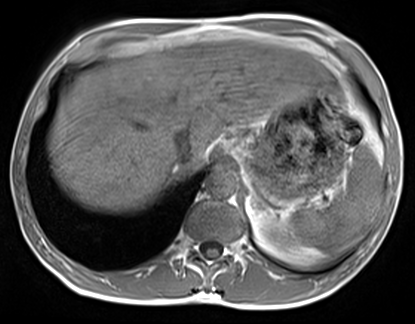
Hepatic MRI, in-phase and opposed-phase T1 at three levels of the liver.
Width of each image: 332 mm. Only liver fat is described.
(1/6) In-phase T1.
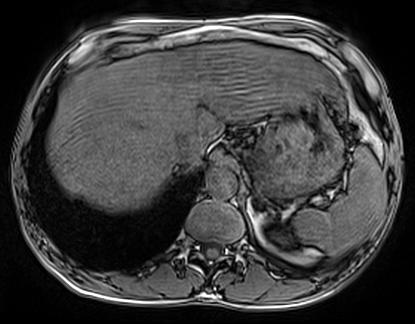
(2/6) T1 out-of-phase.
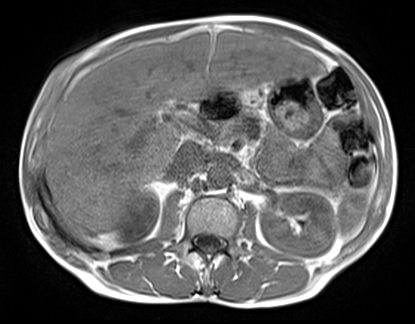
(3/6) In-phase T1.
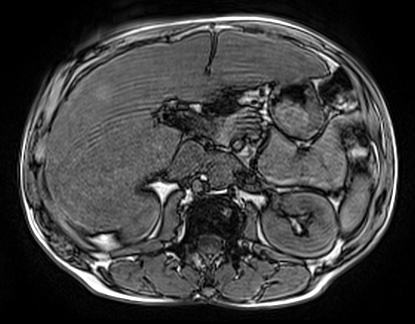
(4/6) Opposed-phase T1.
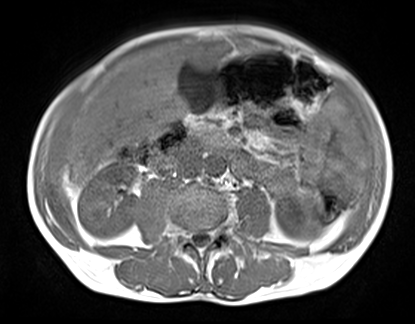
(5/6) T1 in-phase.
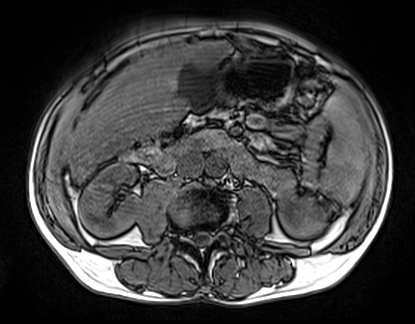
(6/6) Opposed-phase T1.
Findings: The liver loses a little signal on the opposed-phase images.
Conclusion: Steatosis, grade 1 on a scale of 0 to 3.